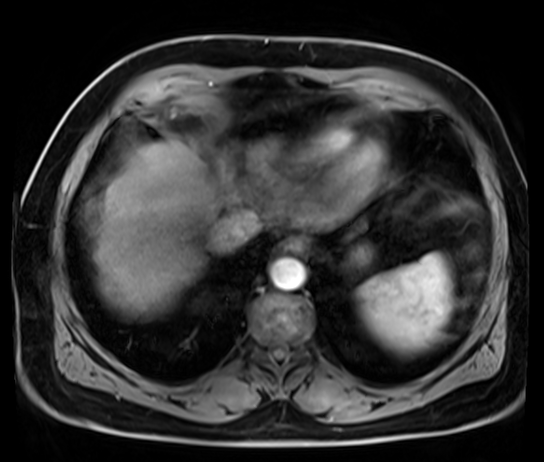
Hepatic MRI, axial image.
T1 fat-sat after contrast, arterial phase.
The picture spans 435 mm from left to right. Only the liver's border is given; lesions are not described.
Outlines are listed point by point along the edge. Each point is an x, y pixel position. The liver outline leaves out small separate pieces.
The liver's border passes through (161, 142) (170, 142) (175, 145) (209, 147) (229, 151) (245, 151) (274, 147) (276, 161) (287, 185) (288, 203) (279, 211) (260, 207) (224, 207) (220, 209) (213, 217) (210, 225) (202, 233) (201, 242) (205, 253) (205, 260) (200, 269) (189, 280) (178, 296) (169, 304) (147, 315) (136, 315) (123, 310) (114, 303) (107, 290) (101, 267) (101, 223) (107, 197) (128, 163) (141, 149).